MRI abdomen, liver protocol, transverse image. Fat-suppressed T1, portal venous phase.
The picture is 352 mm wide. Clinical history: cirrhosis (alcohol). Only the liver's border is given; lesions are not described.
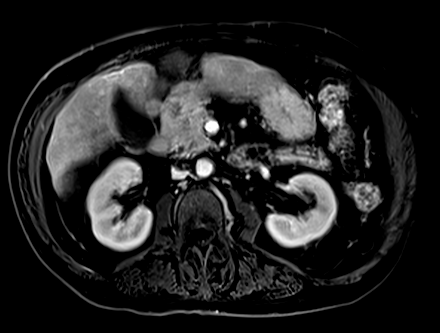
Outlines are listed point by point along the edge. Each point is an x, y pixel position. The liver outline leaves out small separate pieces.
The liver's border passes through 136,65 147,65 153,71 150,90 153,99 157,103 156,110 145,111 142,108 139,108 127,95 120,83 114,85 113,95 108,106 111,140 102,150 98,151 93,156 90,156 80,165 75,165 71,169 71,187 65,193 62,193 56,188 54,176 50,167 50,142 57,121 65,109 92,81 105,77 109,74 122,72. A separate part of the liver in this plane: 210,56 226,56 234,59 249,60 270,71 275,71 276,76 268,82 245,92 237,94 221,92 212,85 204,67 204,61.